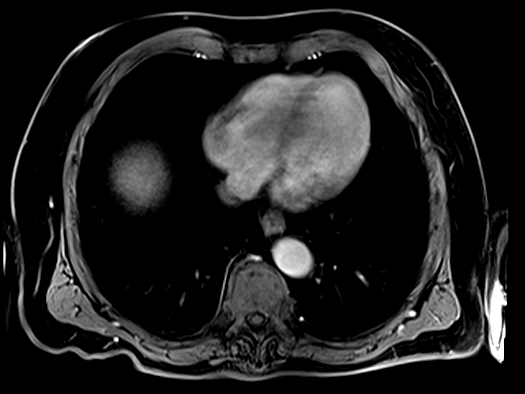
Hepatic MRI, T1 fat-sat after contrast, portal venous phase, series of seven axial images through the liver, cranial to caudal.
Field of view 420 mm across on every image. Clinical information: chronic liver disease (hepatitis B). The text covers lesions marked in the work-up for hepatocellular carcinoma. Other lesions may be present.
Image 1 of 7
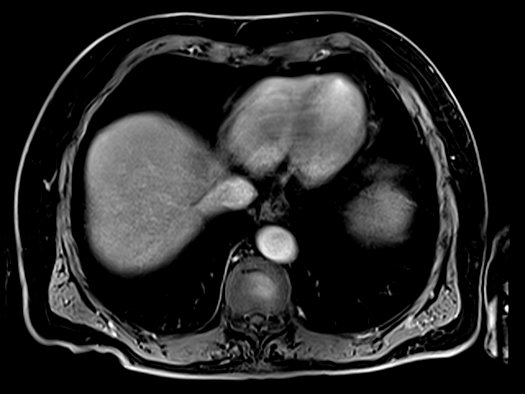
Image 2 of 7
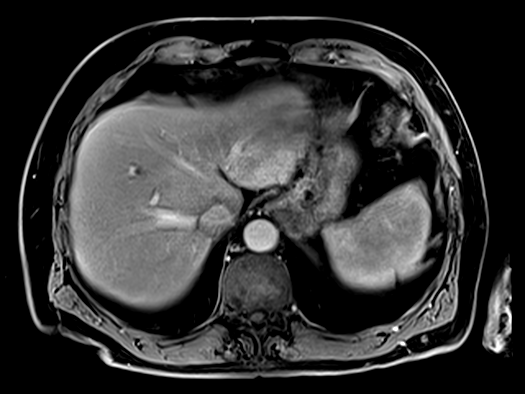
Image 3 of 7
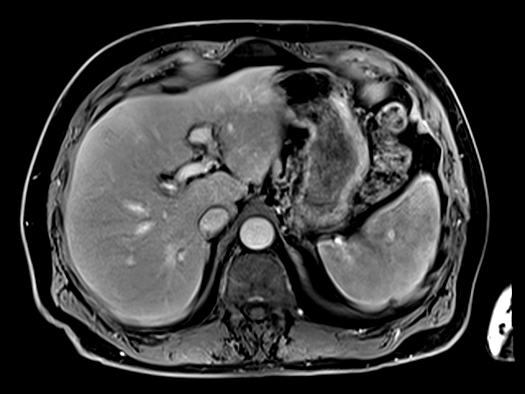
Image 4 of 7
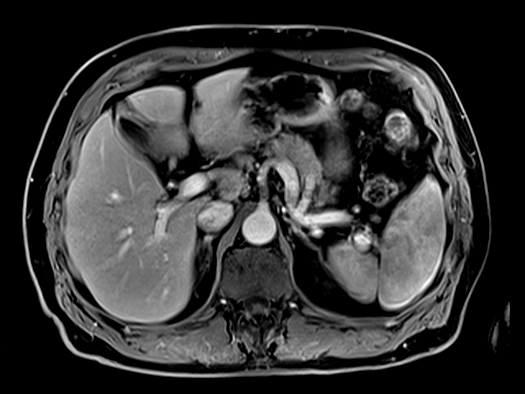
Image 5 of 7
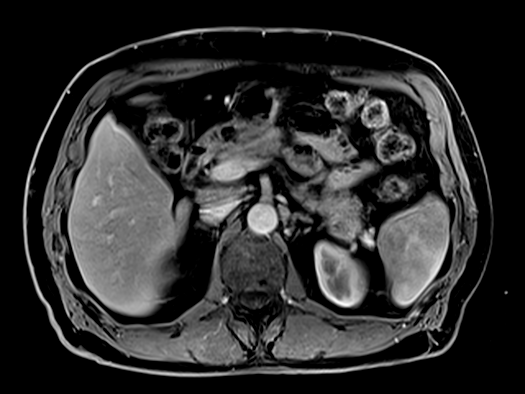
Image 6 of 7
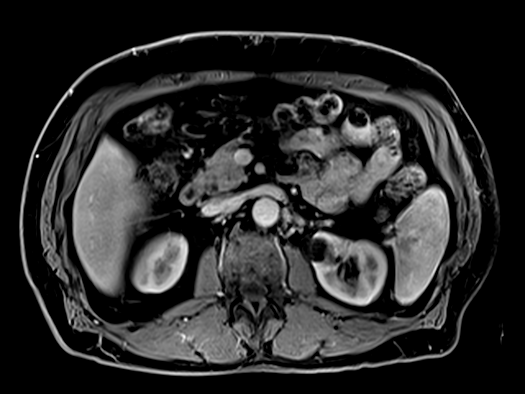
Image 7 of 7
Conclusion: No HCC was found on this exam.